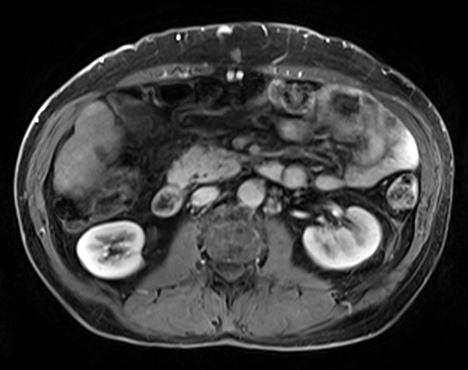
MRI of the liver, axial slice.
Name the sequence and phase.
Arterial phase T1 with fat suppression.
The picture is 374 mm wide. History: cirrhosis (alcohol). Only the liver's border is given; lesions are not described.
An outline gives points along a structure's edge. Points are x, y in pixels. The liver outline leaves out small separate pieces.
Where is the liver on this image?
Liver outline: (98, 103) (102, 104) (112, 116) (112, 121) (117, 132) (113, 149) (112, 151) (109, 151) (100, 142) (98, 142) (94, 146) (93, 150) (100, 163) (99, 174) (88, 184) (69, 191) (63, 190) (58, 186) (56, 181) (58, 159) (74, 137) (83, 114) (93, 105).